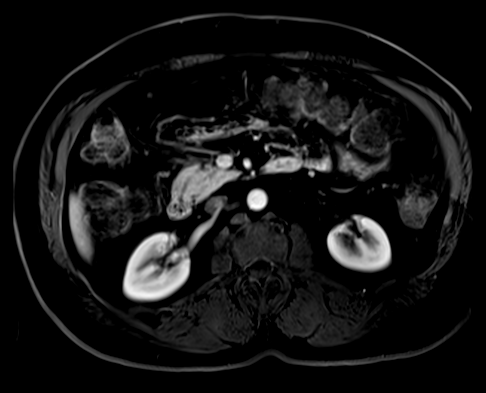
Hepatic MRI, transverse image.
Fat-suppressed T1, portal venous phase.
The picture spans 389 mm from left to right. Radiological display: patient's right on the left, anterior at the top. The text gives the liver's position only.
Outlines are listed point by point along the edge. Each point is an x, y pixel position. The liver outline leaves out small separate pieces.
The outline of the liver runs through (69, 193) (71, 193) (76, 199) (85, 214) (86, 221) (89, 226) (89, 233) (91, 235) (89, 261) (78, 251) (69, 231).